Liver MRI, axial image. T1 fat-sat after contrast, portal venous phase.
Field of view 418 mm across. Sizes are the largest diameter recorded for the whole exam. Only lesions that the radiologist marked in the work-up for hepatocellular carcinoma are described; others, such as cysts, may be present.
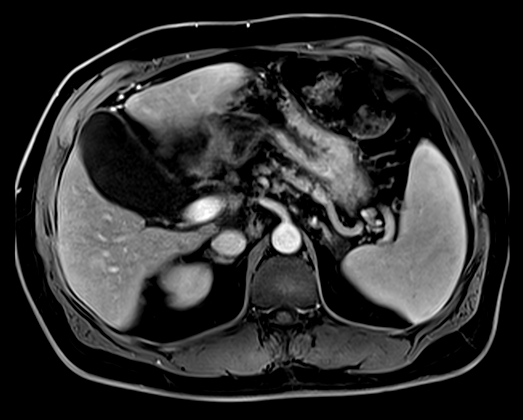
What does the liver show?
This image shows a 21 mm nodule in segment VI. It shows no washout in the portal venous phase and has no enhancing capsule.
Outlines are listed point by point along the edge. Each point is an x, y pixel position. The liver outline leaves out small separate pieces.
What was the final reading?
With all sequences, the radiologist's category is LI-RADS LR-3. Recorded as a presumed dysplastic nodule; not diagnosed as HCC.
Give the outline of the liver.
Liver outline: 75,149 88,187 94,196 110,207 121,210 140,220 142,222 139,229 140,232 145,229 153,229 167,234 191,234 199,231 208,224 214,226 212,231 201,241 181,251 171,252 150,266 150,268 140,278 134,290 134,300 132,302 131,311 122,323 115,323 111,321 102,313 87,305 79,297 71,284 58,250 56,225 58,222 58,209 60,207 61,191 65,180 66,167. A separate part of the liver in this plane: 225,66 238,66 240,70 240,79 227,93 224,103 217,110 185,116 183,118 168,119 166,121 150,123 139,118 127,108 130,100 140,93 174,82 193,72 212,67.